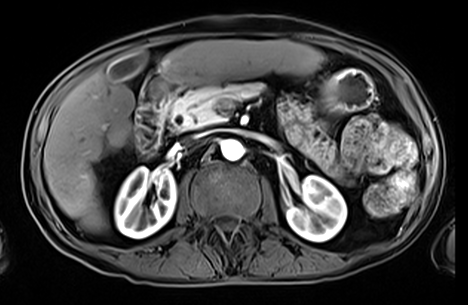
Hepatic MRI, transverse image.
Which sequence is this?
T1 fat-sat after contrast, arterial phase.
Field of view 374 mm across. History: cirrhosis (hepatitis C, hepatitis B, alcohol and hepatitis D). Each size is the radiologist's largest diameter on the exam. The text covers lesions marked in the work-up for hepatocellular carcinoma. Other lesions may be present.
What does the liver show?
12 mm segment 3 lesion. It enhances more than the liver in the arterial phase. It is cut away from its widest part here.
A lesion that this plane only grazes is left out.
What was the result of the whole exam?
On the whole exam it was read as LI-RADS category LR-4 (probably HCC). The radiologist's working diagnosis was a dysplastic nodule.